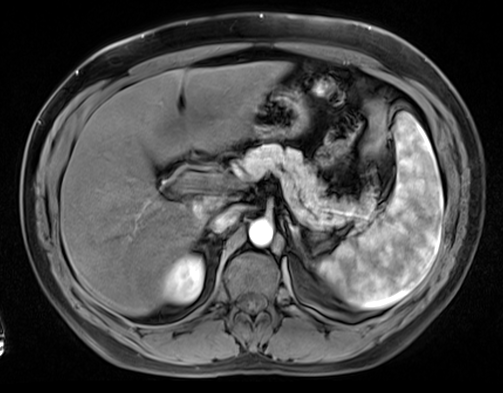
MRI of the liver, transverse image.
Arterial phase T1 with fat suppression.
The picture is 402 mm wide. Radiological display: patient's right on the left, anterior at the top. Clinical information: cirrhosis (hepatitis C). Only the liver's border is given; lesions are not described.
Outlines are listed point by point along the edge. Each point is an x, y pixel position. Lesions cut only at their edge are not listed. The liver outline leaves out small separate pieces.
The outline of the liver runs through 273,63 287,63 288,67 268,83 262,90 259,97 247,113 241,135 235,142 216,150 206,150 200,146 185,147 167,163 153,165 150,183 152,188 157,191 158,198 166,204 179,205 183,198 190,195 229,197 223,206 212,211 204,220 200,234 186,249 186,251 168,264 160,282 159,300 157,303 143,313 132,314 105,301 87,286 75,270 70,260 63,235 62,207 66,178 70,171 78,144 92,119 97,112 115,96 149,79 157,78 168,73 177,71 187,72 228,69 245,65.